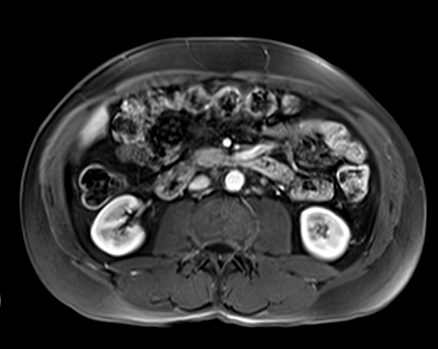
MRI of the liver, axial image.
Portal venous phase T1 with fat suppression.
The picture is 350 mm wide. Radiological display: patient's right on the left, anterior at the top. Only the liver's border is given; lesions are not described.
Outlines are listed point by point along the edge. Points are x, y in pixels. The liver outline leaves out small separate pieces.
The outline of the liver runs through 101,111 105,113 105,127 103,131 87,145 82,147 80,142 84,131.